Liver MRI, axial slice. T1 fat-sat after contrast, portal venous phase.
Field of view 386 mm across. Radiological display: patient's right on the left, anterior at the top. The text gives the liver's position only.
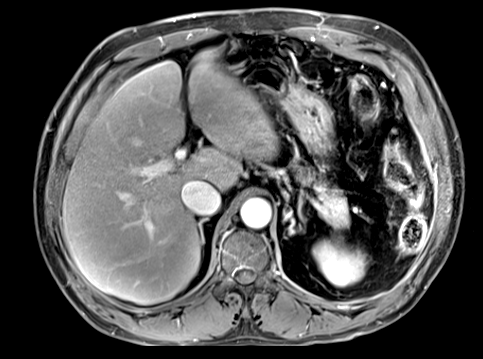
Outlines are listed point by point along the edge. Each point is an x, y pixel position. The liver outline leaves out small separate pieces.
Liver outline: 217,49 217,71 242,83 258,104 273,134 273,152 264,157 251,157 244,152 239,155 227,152 226,155 238,164 238,172 226,188 222,189 203,177 186,182 176,194 178,204 195,222 198,233 197,262 177,288 164,296 147,300 104,290 81,267 72,250 66,223 65,196 88,131 105,104 124,85 154,68 174,63 180,81 176,94 180,137 171,150 172,168 176,170 186,160 204,151 225,151 196,120 191,100 191,82 196,62 201,55.